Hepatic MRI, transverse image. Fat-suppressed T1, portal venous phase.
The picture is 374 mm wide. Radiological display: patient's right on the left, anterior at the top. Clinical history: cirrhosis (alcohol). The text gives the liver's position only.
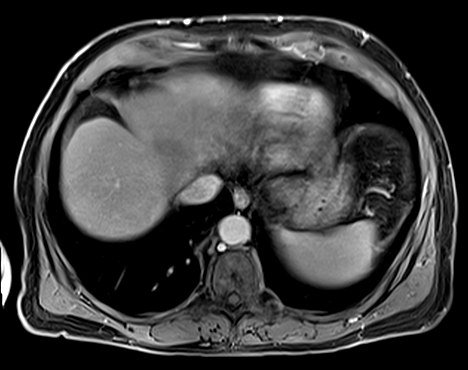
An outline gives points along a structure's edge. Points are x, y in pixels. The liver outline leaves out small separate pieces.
Liver outline: (180, 77) (222, 78) (241, 86) (246, 94) (248, 108) (246, 110) (245, 121) (239, 135) (221, 154) (207, 162) (199, 169) (166, 202) (165, 209) (160, 217) (147, 230) (136, 236) (120, 240) (98, 239) (92, 236) (78, 224) (66, 207) (65, 196) (60, 185) (62, 161) (65, 157) (66, 151) (81, 127) (96, 118) (106, 118) (111, 120) (132, 134) (133, 130) (120, 110) (120, 100) (125, 97) (132, 96) (148, 87).